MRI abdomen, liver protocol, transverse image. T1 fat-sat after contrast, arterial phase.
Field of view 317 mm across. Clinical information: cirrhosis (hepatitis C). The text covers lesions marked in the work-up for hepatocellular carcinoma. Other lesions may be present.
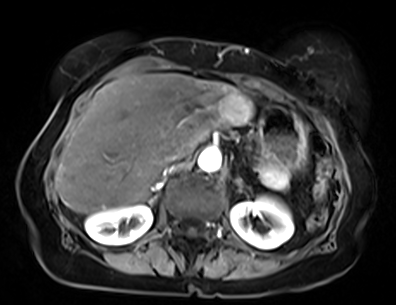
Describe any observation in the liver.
32 mm lesion in the liver. It is hyperenhancing in the arterial phase.
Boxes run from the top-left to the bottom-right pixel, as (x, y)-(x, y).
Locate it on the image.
Position of the lesion: (220, 94)-(253, 125).